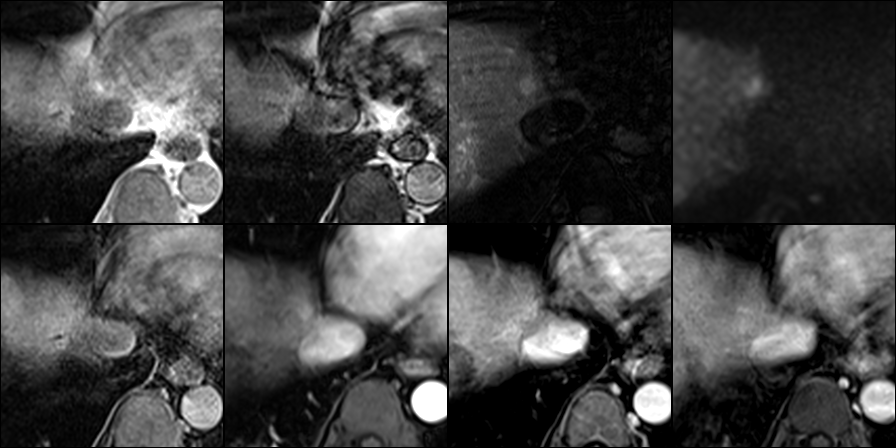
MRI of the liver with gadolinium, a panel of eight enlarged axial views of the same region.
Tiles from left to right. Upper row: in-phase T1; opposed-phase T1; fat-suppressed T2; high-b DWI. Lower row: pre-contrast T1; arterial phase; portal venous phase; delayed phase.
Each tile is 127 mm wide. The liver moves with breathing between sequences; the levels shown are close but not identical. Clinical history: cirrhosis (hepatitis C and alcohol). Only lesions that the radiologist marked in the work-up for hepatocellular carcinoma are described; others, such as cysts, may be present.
Reading: A 12 mm segment 4 observation is seen. It is hyperintense on T2. It has high signal on high b-value diffusion. It is hyperenhancing in the arterial phase. It is not visible on pre-contrast T1, in the portal venous phase or in the delayed phase.
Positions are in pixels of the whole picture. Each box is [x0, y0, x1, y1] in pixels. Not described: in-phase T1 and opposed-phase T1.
On the high-b DWI tile, the observation lies within [744, 77, 762, 97].
Summary: 12 mm observation in segment 4. Major features: arterial phase hyperenhancement. LI-RADS category LR-4 (probably HCC). The major features alone give LR-3; ancillary features allow a step up to LR-4. The radiologist's working diagnosis was a dysplastic nodule.